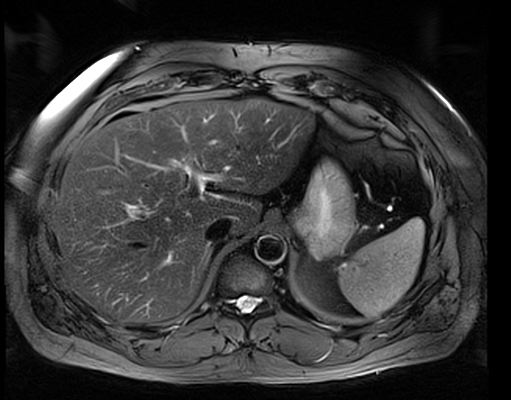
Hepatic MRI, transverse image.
T2 with fat suppression.
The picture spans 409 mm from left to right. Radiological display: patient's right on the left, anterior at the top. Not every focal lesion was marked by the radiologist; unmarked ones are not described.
Impression: No HCC was found on this exam. No cirrhosis was recorded.
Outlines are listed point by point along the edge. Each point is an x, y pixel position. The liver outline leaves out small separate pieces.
Liver outline: (197, 102) (274, 104) (285, 109) (306, 113) (311, 115) (311, 118) (299, 154) (289, 168) (288, 173) (265, 189) (246, 190) (220, 187) (217, 184) (217, 173) (214, 170) (203, 169) (196, 165) (186, 167) (184, 196) (191, 198) (201, 198) (206, 195) (239, 196) (242, 199) (260, 203) (258, 218) (253, 225) (245, 228) (240, 233) (232, 231) (232, 219) (227, 215) (217, 217) (208, 223) (202, 232) (205, 240) (210, 242) (205, 273) (202, 284) (186, 308) (156, 320) (122, 319) (109, 314) (86, 295) (78, 284) (68, 261) (61, 231) (62, 192) (68, 170) (84, 143) (112, 123) (125, 118) (145, 115) (156, 110).